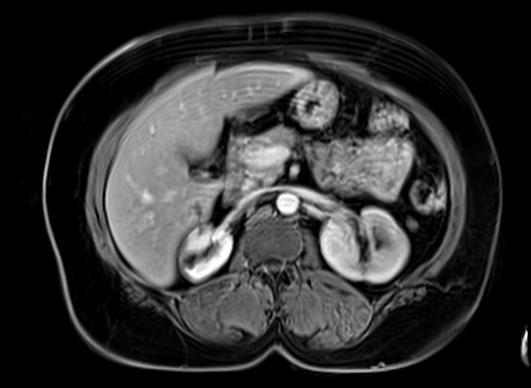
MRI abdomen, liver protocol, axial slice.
Delayed phase T1 with fat suppression.
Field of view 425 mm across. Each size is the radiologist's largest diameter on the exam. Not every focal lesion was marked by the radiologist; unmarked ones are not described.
{"findings": "This image shows a 30 mm segment 7 lesion. It washes out in the delayed phase.",
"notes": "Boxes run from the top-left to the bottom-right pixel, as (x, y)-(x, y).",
"position": "Position of the lesion: (180, 200)-(204, 224).", "impression": "With all sequences, the radiologist's category is LR-5, definitely HCC. Tissue diagnosis: well differentiated HCC."}